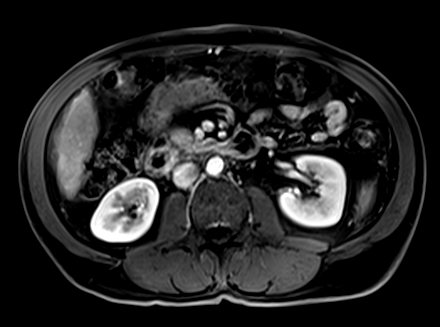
MRI abdomen, liver protocol, transverse image.
Portal venous phase T1 with fat suppression.
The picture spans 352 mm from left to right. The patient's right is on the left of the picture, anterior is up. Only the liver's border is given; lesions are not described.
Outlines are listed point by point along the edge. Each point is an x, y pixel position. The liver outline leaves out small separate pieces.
The outline of the liver runs through 86,89 89,89 96,99 95,137 81,165 80,174 78,176 78,185 73,192 66,195 57,180 57,176 50,166 49,137 50,133 54,129 54,124 60,120 69,101.